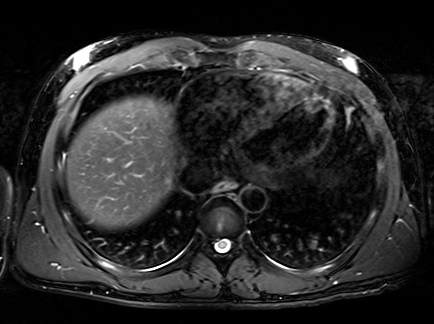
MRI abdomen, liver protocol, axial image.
T2 fat-sat.
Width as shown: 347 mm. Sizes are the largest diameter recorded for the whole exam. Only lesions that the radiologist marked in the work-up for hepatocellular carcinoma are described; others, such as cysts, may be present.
Impression: No hepatocellular carcinoma was diagnosed in this patient. Chronic liver disease without cirrhosis.
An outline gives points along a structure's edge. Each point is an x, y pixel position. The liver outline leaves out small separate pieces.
Liver outline: (137, 97) (155, 98) (160, 100) (170, 110) (173, 118) (174, 139) (176, 145) (176, 171) (174, 182) (168, 196) (158, 208) (143, 221) (124, 229) (107, 229) (95, 225) (85, 219) (73, 203) (69, 190) (69, 155) (71, 146) (80, 132) (102, 112) (124, 100).